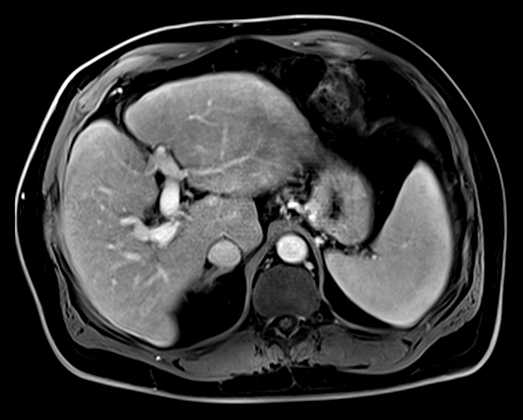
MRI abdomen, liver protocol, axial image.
Fat-suppressed T1, portal venous phase.
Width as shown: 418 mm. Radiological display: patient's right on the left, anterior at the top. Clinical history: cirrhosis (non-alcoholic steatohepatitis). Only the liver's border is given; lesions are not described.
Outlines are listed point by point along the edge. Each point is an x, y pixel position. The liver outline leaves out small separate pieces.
The liver's border passes through (225, 79) (249, 80) (272, 92) (304, 127) (307, 133) (304, 148) (287, 171) (245, 192) (244, 199) (256, 230) (256, 239) (252, 243) (241, 244) (223, 228) (205, 240) (200, 263) (166, 295) (164, 311) (169, 334) (161, 339) (145, 332) (134, 331) (106, 310) (77, 258) (73, 233) (73, 183) (79, 157) (87, 138) (100, 125) (120, 135) (144, 158) (150, 177) (152, 198) (142, 210) (142, 222) (150, 228) (164, 229) (172, 221) (195, 210) (209, 194) (210, 185) (196, 180) (181, 165) (177, 156) (162, 143) (152, 142) (137, 134) (130, 124) (130, 116) (141, 103) (153, 96) (191, 83).